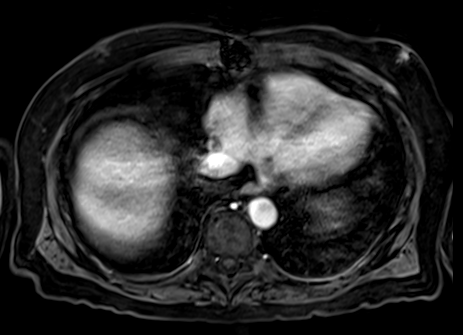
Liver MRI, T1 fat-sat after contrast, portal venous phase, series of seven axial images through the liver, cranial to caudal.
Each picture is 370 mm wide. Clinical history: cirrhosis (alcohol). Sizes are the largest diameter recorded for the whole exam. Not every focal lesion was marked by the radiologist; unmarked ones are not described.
(1/7)
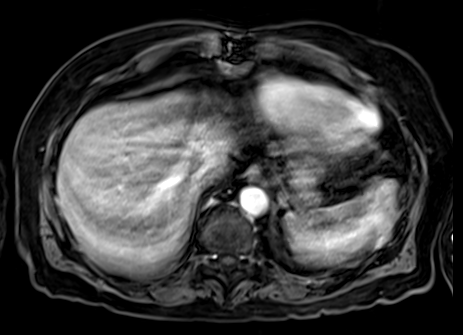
(2/7)
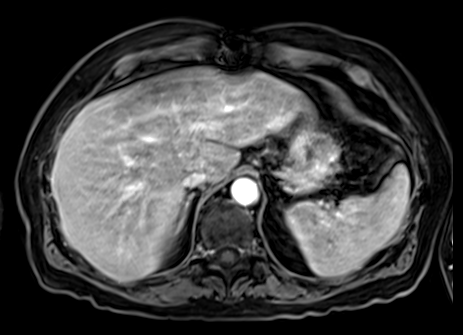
(3/7) A nodule in segments 2 and 4 has nearly the same signal as the liver in the portal venous phase.
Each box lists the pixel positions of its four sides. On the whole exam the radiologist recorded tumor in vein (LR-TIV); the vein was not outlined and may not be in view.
The nodule lies within left=180, top=116, right=227, bottom=160.
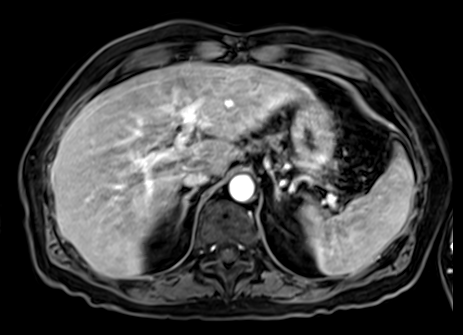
(4/7) The nodule is seen again. The nodule lies within left=188, top=118, right=219, bottom=151.
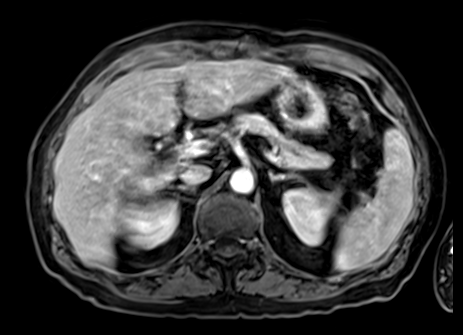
(5/7)
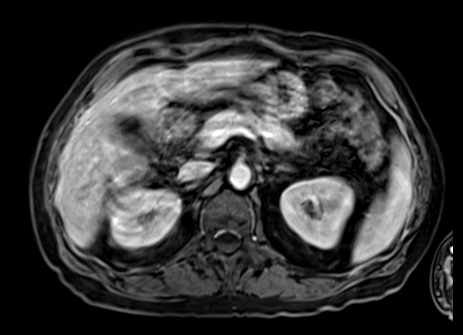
(6/7)
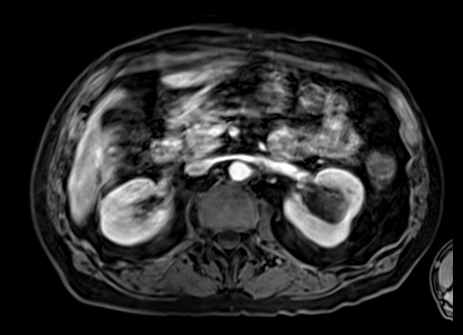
(7/7)
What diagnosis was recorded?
One lesion marked on this exam: nodule in segments 2 and 4, biopsy-proven HCC. Recorded pattern: single tumor; Barcelona criteria: early stage. Background liver as recorded for the exam: mild cirrhotic distortion.